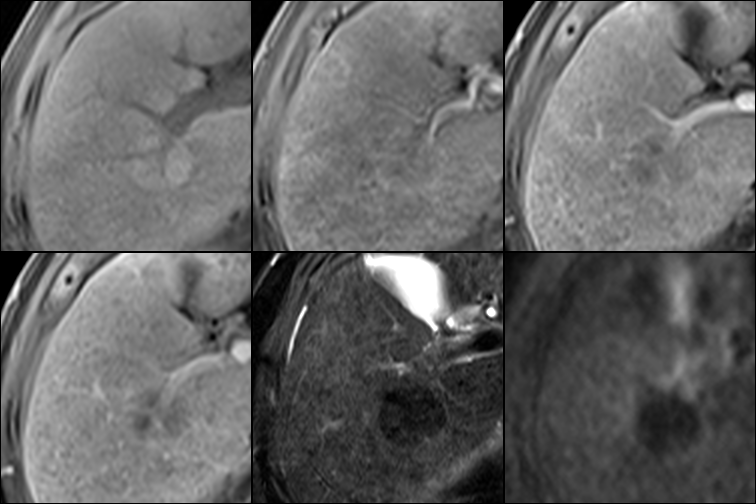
MRI abdomen, liver protocol with an extracellular gadolinium agent, six enlarged views of one part of the liver in one picture.
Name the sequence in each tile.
Tiles from left to right. Upper row: pre-contrast T1; arterial phase; portal venous phase. Lower row: delayed phase; fat-suppressed T2; high-b DWI.
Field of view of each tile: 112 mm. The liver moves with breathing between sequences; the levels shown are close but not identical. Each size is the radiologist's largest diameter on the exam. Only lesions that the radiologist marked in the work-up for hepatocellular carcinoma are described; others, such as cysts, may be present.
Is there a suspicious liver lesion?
There is a 34 mm mass in segment 5. It is slightly brighter than the liver on pre-contrast T1. It has nearly the same signal as the liver in the arterial phase. It washes out in the portal venous phase. It is darker than the liver in the delayed phase (washout). It is hypointense on T2. It is visible on high b-value diffusion. An enhancing capsule was recorded for this lesion. Arterial phase hyperenhancement was recorded for this lesion but is not obvious on these views.
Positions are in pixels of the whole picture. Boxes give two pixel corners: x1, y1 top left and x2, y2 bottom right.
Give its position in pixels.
On the pre-contrast T1 tile, the mass lies within x1=134 y1=134 x2=190 y2=190.
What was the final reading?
Mass of 34 mm in segment 5. Also recorded: nodule-in-nodule architecture and fat in the lesion. LI-RADS LR-5. Tissue diagnosis: well differentiated HCC.